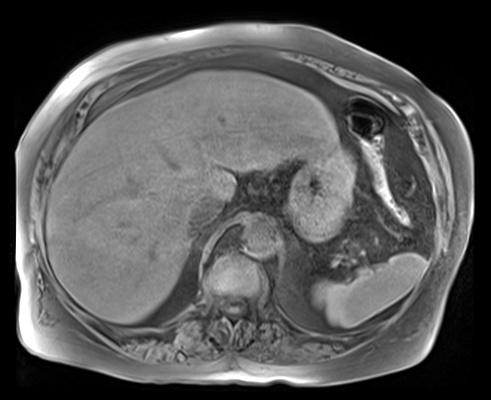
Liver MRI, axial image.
Fat-suppressed T1 before contrast.
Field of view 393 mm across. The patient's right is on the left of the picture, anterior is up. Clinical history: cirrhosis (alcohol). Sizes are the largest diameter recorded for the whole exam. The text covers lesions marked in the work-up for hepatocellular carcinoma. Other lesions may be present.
FINDINGS: There is a 13 mm segment 8 lesion. It can be seen on pre-contrast T1. It is cut away from its widest part here.
Conclusion: Reading of the full exam: LR-5 (definitely HCC). HCC by imaging criteria.